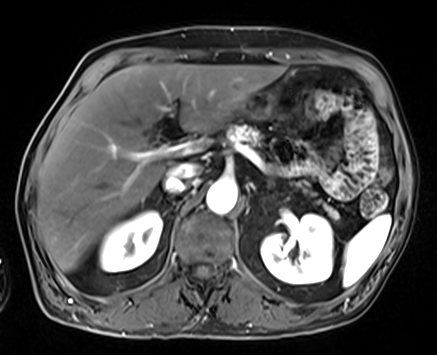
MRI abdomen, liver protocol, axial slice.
Fat-suppressed T1, arterial phase.
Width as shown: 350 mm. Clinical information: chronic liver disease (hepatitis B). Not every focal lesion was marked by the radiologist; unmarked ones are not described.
Impression: No HCC was found on this exam.
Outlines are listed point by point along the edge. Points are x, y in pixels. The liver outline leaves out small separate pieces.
The liver's border passes through (145, 65) (231, 68) (272, 67) (285, 69) (281, 74) (277, 75) (261, 87) (246, 94) (220, 121) (204, 130) (194, 133) (188, 133) (183, 130) (181, 127) (183, 104) (181, 96) (176, 94) (162, 107) (156, 117) (139, 131) (144, 143) (144, 146) (141, 149) (133, 150) (113, 142) (110, 145) (110, 150) (116, 157) (129, 162) (134, 162) (134, 165) (129, 170) (120, 186) (119, 195) (121, 198) (127, 194) (145, 168) (156, 165) (162, 165) (162, 167) (156, 180) (143, 199) (130, 211) (107, 227) (103, 234) (85, 253) (78, 264) (69, 270) (66, 270) (60, 264) (52, 250) (41, 212) (40, 183) (45, 167) (63, 132) (85, 103) (120, 72) (127, 68).